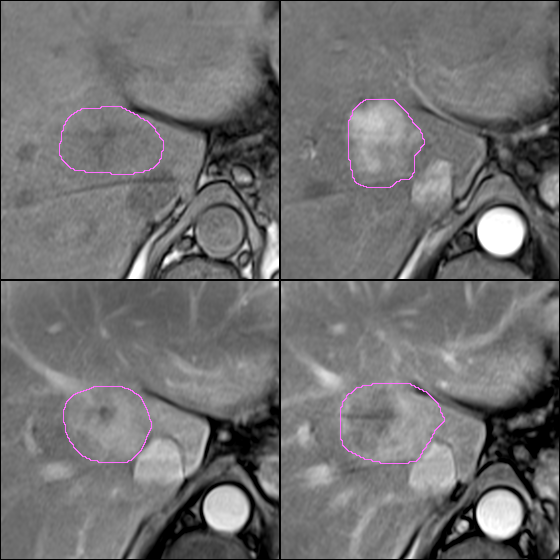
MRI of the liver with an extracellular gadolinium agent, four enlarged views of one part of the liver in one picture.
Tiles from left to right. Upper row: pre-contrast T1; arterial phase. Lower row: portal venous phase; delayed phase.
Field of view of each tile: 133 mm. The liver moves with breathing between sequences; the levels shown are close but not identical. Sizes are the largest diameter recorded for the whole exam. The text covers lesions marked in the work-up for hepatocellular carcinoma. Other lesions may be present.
FINDINGS: A 70 mm segment 1 mass is seen. It has low signal on pre-contrast T1. It shows arterial phase hyperenhancement. It is brighter than the liver in the portal venous phase. It has nearly the same signal as the liver in the delayed phase. An enhancing capsule was recorded for this lesion. Washout was recorded for this lesion and is subtle at most on these views. It is cut away from its widest part on these views.
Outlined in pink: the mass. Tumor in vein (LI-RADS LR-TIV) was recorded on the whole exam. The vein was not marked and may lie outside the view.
Conclusion: 70 mm mass in segment 1. Further features on the exam: mosaic architecture. Recorded as hepatocellular carcinoma.